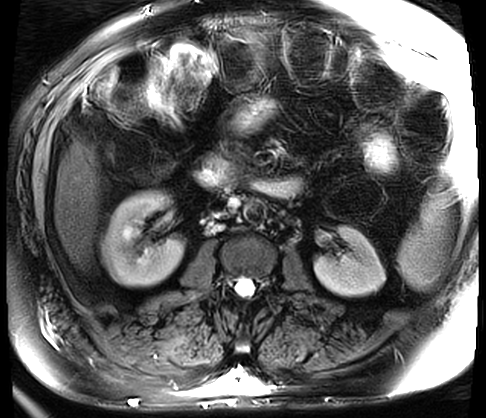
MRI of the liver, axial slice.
Fat-suppressed T2.
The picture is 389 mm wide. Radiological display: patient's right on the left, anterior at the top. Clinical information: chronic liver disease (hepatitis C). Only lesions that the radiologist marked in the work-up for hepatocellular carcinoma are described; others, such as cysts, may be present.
Summary: This patient had no HCC.
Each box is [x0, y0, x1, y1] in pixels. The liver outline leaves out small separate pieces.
The liver lies within [57, 144, 95, 275].